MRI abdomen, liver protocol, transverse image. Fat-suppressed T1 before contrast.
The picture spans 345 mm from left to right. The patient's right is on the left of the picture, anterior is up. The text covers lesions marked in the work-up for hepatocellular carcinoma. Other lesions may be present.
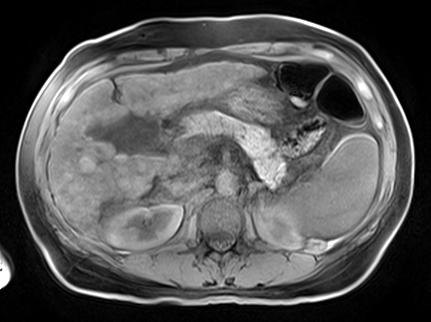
- Findings: There is an observation of 16 mm in segment V. It is hyperintense on pre-contrast T1.
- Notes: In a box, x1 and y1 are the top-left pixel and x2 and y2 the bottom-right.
- Position: The observation lies within x1=80 y1=157 x2=95 y2=172.
- Impression: With all sequences, the radiologist's category is LR-3, intermediate probability of malignancy. Recorded as a presumed dysplastic nodule; not diagnosed as HCC.